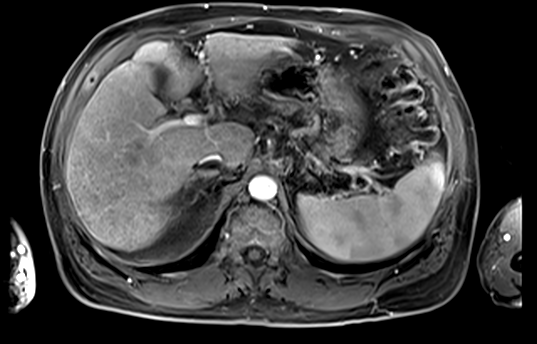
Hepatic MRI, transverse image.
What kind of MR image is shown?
T1 fat-sat after contrast, portal venous phase.
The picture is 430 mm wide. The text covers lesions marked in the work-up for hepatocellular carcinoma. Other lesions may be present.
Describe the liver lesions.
34 mm mass in segment 5. It is darker than the liver in the portal venous phase (washout). The radiologist also recorded an enhancing capsule in the portal venous phase.
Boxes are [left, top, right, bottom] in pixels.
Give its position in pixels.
The mass lies within [122, 138, 163, 168].
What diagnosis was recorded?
On the whole exam it was read as LI-RADS LR-5. Biopsy: well differentiated hepatocellular carcinoma.